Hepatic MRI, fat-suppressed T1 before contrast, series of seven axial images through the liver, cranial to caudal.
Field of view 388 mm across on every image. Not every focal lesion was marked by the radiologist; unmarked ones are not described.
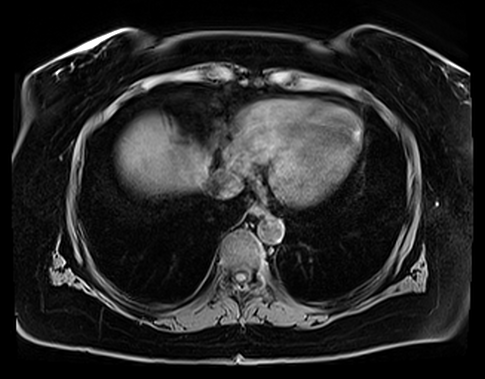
Image 1 of 7
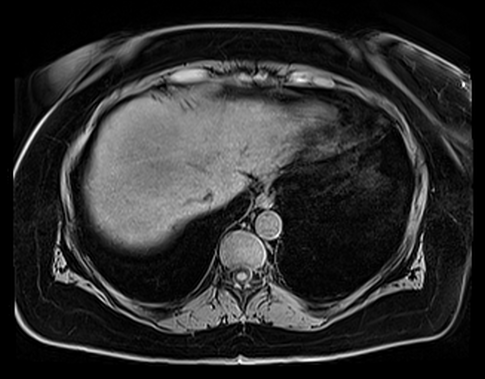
Image 2 of 7
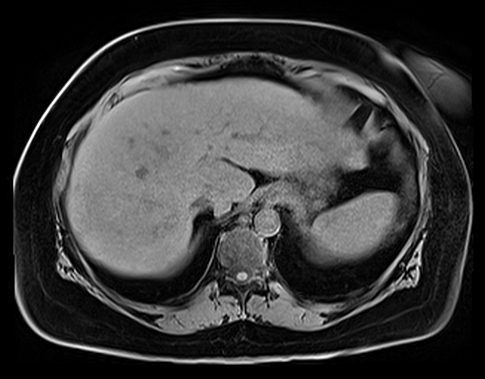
Image 3 of 7
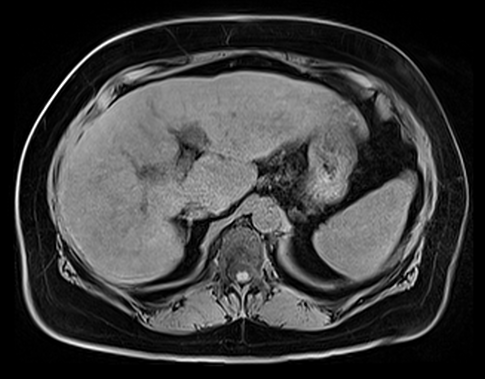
Image 4 of 7
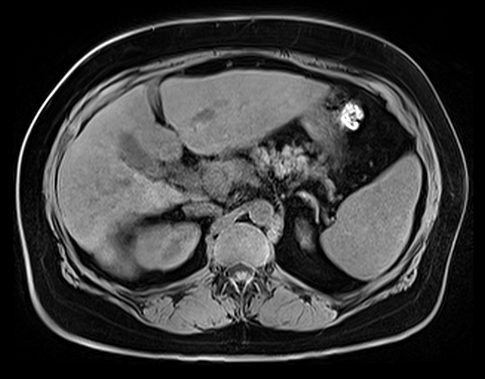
Image 5 of 7
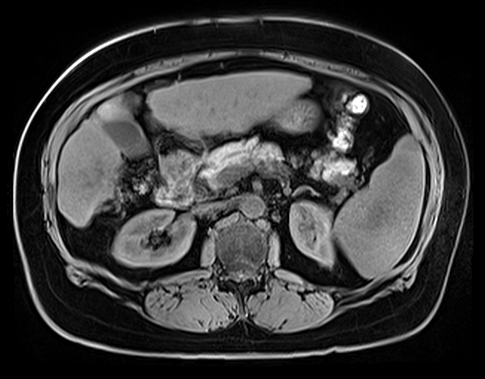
Image 6 of 7
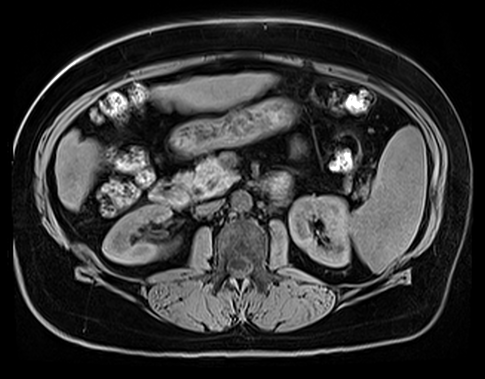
Image 7 of 7
{"impression": "This patient had no HCC. Background: cirrhosis."}